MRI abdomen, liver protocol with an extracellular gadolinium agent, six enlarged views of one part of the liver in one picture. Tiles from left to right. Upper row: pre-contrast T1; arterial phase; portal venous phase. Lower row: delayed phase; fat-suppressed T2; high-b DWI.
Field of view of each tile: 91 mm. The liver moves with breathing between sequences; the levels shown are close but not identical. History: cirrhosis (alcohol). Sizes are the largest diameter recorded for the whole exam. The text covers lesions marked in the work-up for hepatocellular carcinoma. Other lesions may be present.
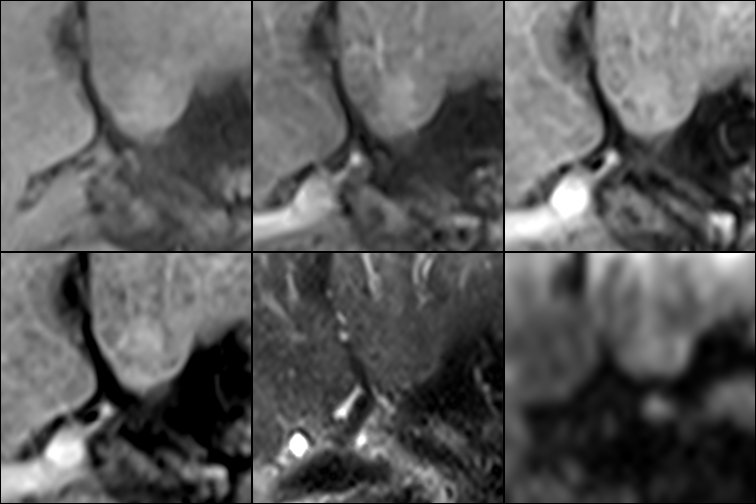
This image shows a 25 mm segment III lesion. It has high signal on pre-contrast T1. It is brighter than the liver in the arterial phase. It is brighter than the liver in the portal venous phase. It is brighter than the liver in the delayed phase. It is about isointense to the liver on T2. It is slightly brighter than the liver on high b-value diffusion. The radiologist also recorded an enhancing capsule. Washout was recorded for this lesion but is not obvious on these views.
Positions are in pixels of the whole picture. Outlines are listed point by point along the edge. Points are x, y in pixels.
Outline of the lesion on the portal venous phase tile: (647, 73) (666, 73) (676, 87) (676, 121) (663, 129) (636, 124) (624, 113) (627, 89) (634, 80). Major LI-RADS features recorded: arterial phase hyperenhancement, washout and an enhancing capsule. Further features on the exam: fat in the lesion. LI-RADS LR-5. Diagnosed as hepatocellular carcinoma on imaging.